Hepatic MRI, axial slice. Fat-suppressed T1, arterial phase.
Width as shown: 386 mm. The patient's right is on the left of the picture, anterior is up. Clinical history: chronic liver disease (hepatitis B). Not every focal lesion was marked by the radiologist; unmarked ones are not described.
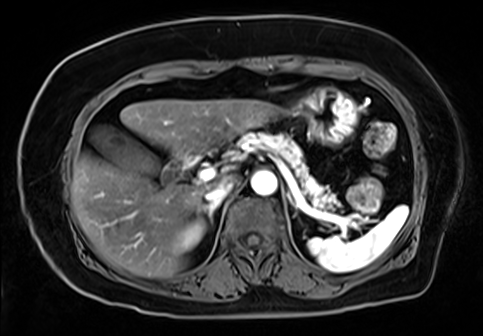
This patient had no HCC.
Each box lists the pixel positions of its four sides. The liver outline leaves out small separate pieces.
The liver lies within left=73, top=157, right=237, bottom=277. A separate part of the liver in this plane: left=121, top=100, right=287, bottom=155.